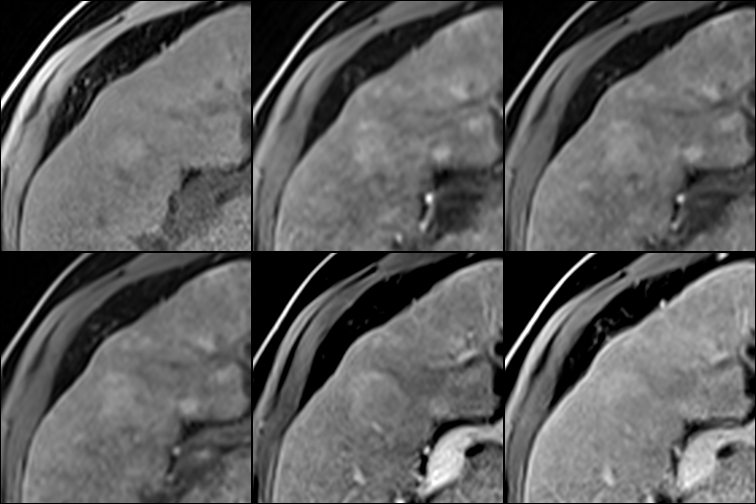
MRI abdomen, liver protocol with gadolinium, a panel of six enlarged axial views of the same region.
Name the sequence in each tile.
Top row, left to right: pre-contrast T1; arterial phase, first of three in one breath-hold; arterial phase, second of three in one breath-hold. Bottom row: third of three arterial acquisitions; portal venous phase; delayed phase.
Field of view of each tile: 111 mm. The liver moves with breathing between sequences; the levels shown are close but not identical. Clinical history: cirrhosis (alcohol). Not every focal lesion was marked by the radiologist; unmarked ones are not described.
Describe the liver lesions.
This image shows an observation of 2.8 cm in segment VIII. It is mildly hyperintense on pre-contrast T1. It is hyperintense in the arterial phase. It does not wash out in the portal venous phase. It shows no washout in the delayed phase. The radiologist also recorded an enhancing capsule.
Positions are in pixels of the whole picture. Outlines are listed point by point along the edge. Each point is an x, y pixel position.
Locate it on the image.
On the third arterial phase tile, the outline of the observation runs through 116,373 136,377 147,388 151,396 151,413 146,419 136,424 121,424 112,421 105,413 102,403 103,381. On the pre-contrast T1 tile, the outline of the observation runs through 121,128 143,139 143,156 129,165 118,162 109,153 109,142 115,131.
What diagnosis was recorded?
2.8 cm segment VIII observation. Major features: arterial phase hyperenhancement and an enhancing capsule. LI-RADS category LR-5 (definitely HCC). HCC by imaging criteria.